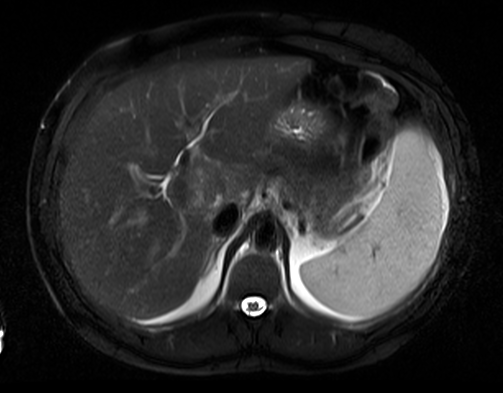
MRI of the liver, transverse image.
T2 with fat suppression.
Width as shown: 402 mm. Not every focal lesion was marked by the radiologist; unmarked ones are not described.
FINDINGS: A 70 mm lesion in segment I is seen. It is slightly brighter than the liver on T2.
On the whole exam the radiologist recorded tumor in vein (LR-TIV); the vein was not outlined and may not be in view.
Summary: Recorded diagnosis: HCC.